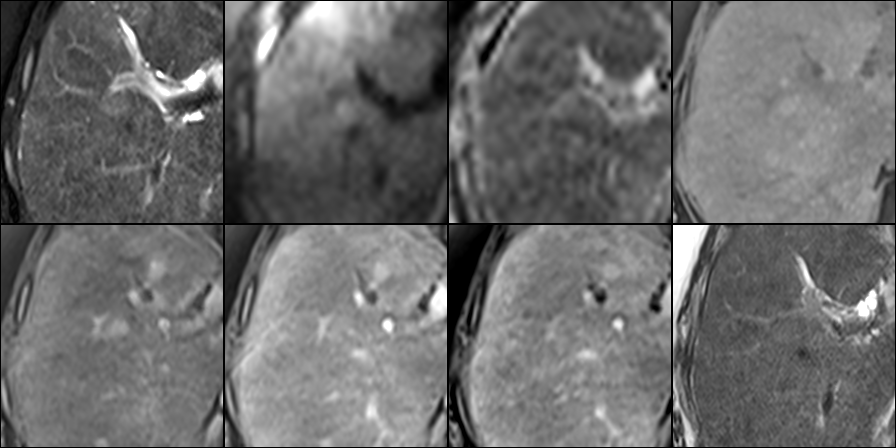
Liver MRI with gadolinium, eight enlarged views of one part of the liver in one picture.
Top row, left to right: fat-suppressed T2; high-b DWI; ADC map; pre-contrast T1. Bottom row: arterial phase; portal venous phase; delayed phase; T2 HASTE.
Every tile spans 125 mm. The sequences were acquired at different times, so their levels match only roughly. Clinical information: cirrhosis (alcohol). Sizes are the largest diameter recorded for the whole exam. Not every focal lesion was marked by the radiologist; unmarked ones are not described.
There is a 14 mm segment 5 observation. It is mildly hyperintense on T2. It is brighter than the liver on pre-contrast T1. It enhances more than the liver in the arterial phase. It has nearly the same signal as the liver in the portal venous phase. It has nearly the same signal as the liver in the delayed phase and has an enhancing capsule. It has no correlate on high b-value diffusion or on the ADC map. The radiologist also recorded washout, which is at most subtle on these views. There is no restricted diffusion.
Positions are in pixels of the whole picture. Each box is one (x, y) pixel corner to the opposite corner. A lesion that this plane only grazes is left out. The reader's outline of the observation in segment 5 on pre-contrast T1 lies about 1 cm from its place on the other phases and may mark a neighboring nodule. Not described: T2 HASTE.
On the portal venous phase tile, the observation in segment 5 lies within (332, 318) to (349, 334). LI-RADS LR-5. HCC by imaging criteria. Another marked finding is an observation of 15 mm in segment 4 (LR-4, presumed dysplastic nodule).